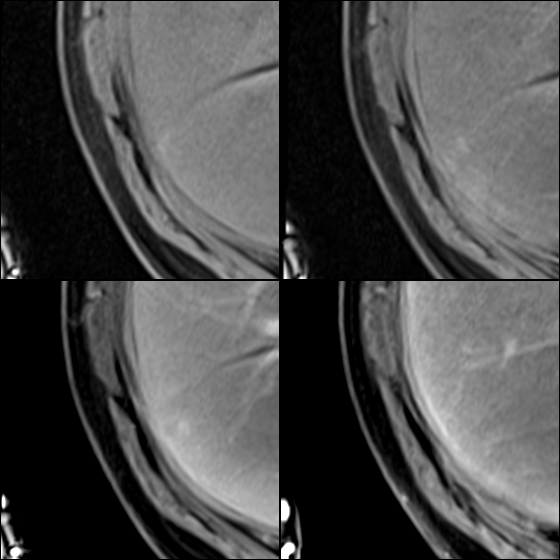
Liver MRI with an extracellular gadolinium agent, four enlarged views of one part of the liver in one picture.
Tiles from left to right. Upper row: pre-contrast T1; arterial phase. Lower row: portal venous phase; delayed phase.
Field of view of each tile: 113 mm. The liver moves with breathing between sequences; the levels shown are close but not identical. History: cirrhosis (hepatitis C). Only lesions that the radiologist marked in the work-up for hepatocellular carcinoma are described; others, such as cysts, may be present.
Findings: This image shows a 1.9 cm lesion in segment 7. It has nearly the same signal as the liver on pre-contrast T1. It is hyperintense in the arterial phase. It is about isointense to the liver in the portal venous phase and is bordered by an enhancing capsule. It has nearly the same signal as the liver in the delayed phase. The radiologist also recorded washout in the portal venous phase, which is at most subtle on these views.
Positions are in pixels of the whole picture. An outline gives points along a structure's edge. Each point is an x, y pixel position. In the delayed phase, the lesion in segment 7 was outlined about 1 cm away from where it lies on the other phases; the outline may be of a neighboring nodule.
On the portal venous phase tile, the outline of the lesion runs through 166,416 182,419 182,433 175,439 175,452 170,450 162,435 162,421.
Impression: 1.9 cm segment 7 lesion. Major LI-RADS features recorded: arterial phase hyperenhancement, washout and an enhancing capsule. LI-RADS LR-5. Biopsy: well differentiated hepatocellular carcinoma.